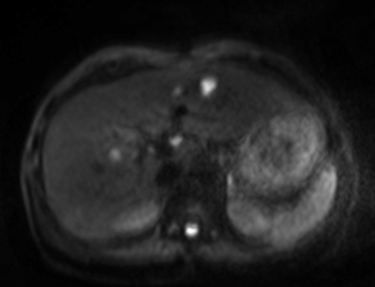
Liver MRI, axial slice.
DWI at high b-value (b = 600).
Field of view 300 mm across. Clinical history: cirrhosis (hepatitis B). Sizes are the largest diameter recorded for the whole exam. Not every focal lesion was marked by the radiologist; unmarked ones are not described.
Findings: This image shows a nodule of 14 mm in segment 5. It has high signal on high b-value diffusion. A 12 mm nodule in segment 2 is seen. It is hyperintense on high b-value diffusion. There is an 18 mm nodule in segment 2. It is much brighter than the liver on high b-value diffusion.